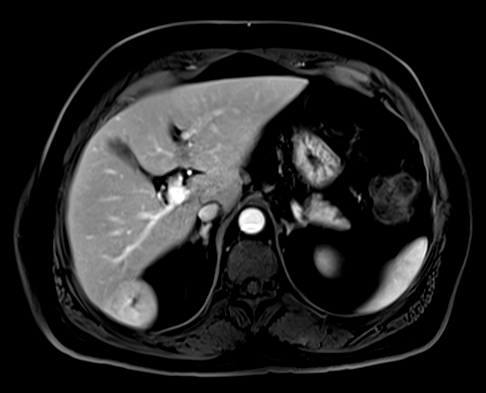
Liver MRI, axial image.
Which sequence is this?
T1 fat-sat after contrast, portal venous phase.
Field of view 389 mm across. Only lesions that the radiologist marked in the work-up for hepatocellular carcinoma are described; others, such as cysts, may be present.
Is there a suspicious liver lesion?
50 mm mass in segments 6 and 7. It remains hyperintense to the liver in the portal venous phase without washout. An enhancing capsule in the portal venous phase was recorded for this lesion.
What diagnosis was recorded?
With all sequences, the radiologist's category is LR-5, definitely HCC. Diagnosed as hepatocellular carcinoma on imaging.